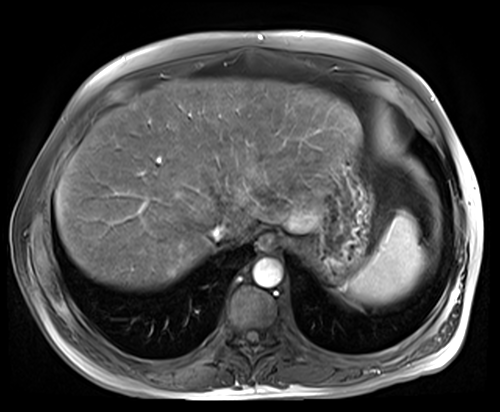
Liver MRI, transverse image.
Arterial phase T1 with fat suppression.
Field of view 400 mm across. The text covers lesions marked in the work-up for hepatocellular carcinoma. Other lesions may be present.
Description: An observation of 28 mm in segment II is seen. It enhances more than the liver in the arterial phase.
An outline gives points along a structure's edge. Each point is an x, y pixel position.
Outline of the observation: 298,215 316,216 317,221 309,231 287,231 284,228 284,221 290,216.
IMPRESSION: Reading of the full exam: LI-RADS LR-5. Diagnosed as hepatocellular carcinoma on imaging.